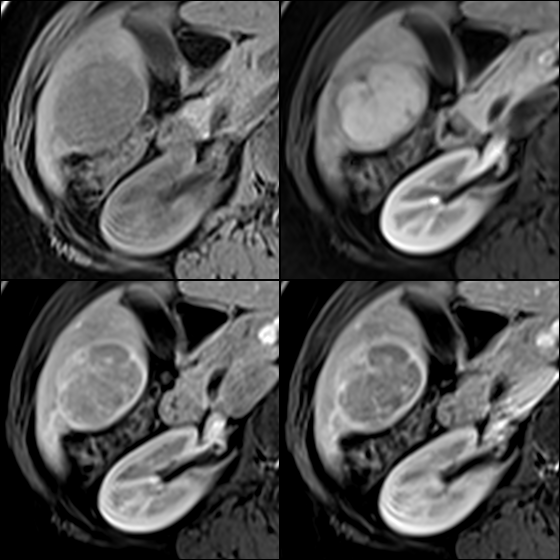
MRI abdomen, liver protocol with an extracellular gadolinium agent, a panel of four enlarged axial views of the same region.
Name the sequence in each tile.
Top row, left to right: pre-contrast T1; arterial phase. Bottom row: portal venous phase; delayed phase.
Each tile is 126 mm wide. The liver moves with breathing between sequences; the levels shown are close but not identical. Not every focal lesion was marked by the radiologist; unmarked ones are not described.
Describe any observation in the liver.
This image shows a 47 mm lesion in segment V. It has low signal on pre-contrast T1. It is hyperenhancing in the arterial phase. It is darker than the liver in the portal venous phase (washout) and has an enhancing capsule. It washes out in the delayed phase.
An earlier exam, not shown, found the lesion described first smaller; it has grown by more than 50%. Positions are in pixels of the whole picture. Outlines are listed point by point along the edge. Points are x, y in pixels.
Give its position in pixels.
Outline of the lesion on the pre-contrast T1 tile: 103,60 120,60 134,68 143,91 142,112 116,141 95,146 65,144 59,138 59,132 54,125 56,94 76,68.
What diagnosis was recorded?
47 mm segment V lesion. Further features on the exam: mosaic architecture. LR-5 (definitely HCC). Biopsy: well differentiated hepatocellular carcinoma.